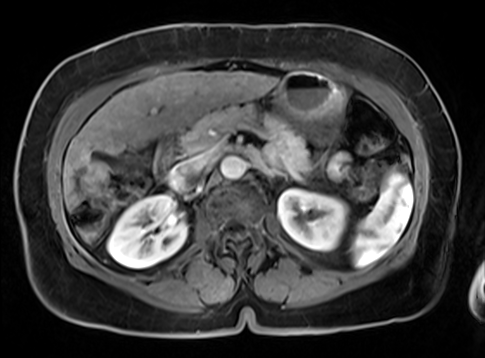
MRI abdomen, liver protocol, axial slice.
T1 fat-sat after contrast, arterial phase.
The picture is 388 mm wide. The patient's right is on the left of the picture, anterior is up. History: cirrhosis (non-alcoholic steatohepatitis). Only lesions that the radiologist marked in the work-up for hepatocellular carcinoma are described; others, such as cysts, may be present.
- Findings: 3.0 cm lesion in segment V. It is about isointense to the liver in the arterial phase. Arterial phase hyperenhancement was recorded for this lesion but is not obvious on this image.
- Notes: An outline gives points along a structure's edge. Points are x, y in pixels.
- Position: Outline of the lesion: (92, 164) (100, 164) (107, 171) (108, 181) (102, 191) (95, 194) (87, 194) (81, 187) (81, 178) (87, 173) (88, 168).
- Impression: On the whole exam it was read as LR-5 (definitely HCC). Biopsy: well differentiated hepatocellular carcinoma.